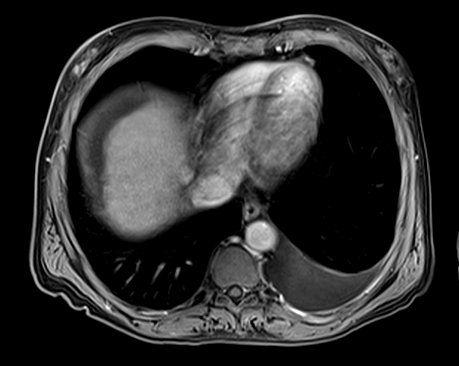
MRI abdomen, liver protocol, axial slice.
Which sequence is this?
Fat-suppressed T1, portal venous phase.
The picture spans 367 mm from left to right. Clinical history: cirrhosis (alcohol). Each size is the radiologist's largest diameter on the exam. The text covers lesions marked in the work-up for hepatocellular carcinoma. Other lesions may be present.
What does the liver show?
A 16 mm segment 8 lesion is seen. It is brighter than the liver in the portal venous phase. The radiologist also recorded an enhancing capsule in the portal venous phase. Washout in the portal venous phase was recorded for this lesion but is not obvious on this image.
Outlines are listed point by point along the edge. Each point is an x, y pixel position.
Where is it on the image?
Outline of the lesion: 185,169 191,170 191,177 188,183 183,183 181,180 181,173.
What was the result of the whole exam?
Reading of the full exam: LR-5 (definitely HCC). HCC by imaging criteria.